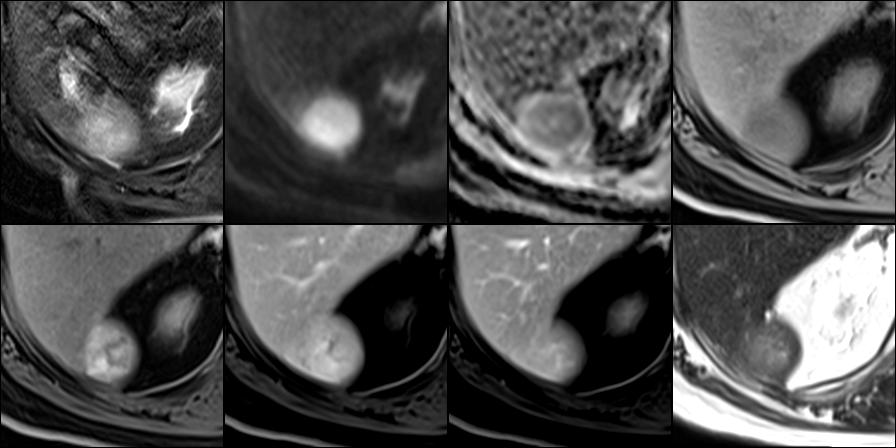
MRI abdomen, liver protocol with gadolinium, eight enlarged views of one part of the liver in one picture.
Tiles from left to right. Upper row: fat-suppressed T2; high-b DWI; ADC map; pre-contrast T1. Lower row: arterial phase; portal venous phase; delayed phase; T2 HASTE.
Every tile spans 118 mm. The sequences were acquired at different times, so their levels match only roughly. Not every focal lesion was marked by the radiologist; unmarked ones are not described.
A 5.0 cm mass in segments VI and VII is seen. It is hyperintense on T2. It is much brighter than the liver on high b-value diffusion. It is visible on the ADC map. It is darker than the liver on pre-contrast T1. It enhances more than the liver in the arterial phase. It remains hyperintense to the liver in the portal venous phase without washout. It has nearly the same signal as the liver in the delayed phase. The radiologist also recorded an enhancing capsule. These views pass off its widest part.
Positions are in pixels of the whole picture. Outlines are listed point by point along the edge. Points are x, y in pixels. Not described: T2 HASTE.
Outline of the mass on the arterial phase tile: 104,321 119,323 134,335 134,371 131,376 124,379 100,379 88,374 85,369 87,367 83,360 85,338 94,326. Outline of the mass on the high-b DWI tile: 326,94 342,97 359,109 359,135 356,141 347,148 320,146 303,129 305,110 310,104. Major LI-RADS features recorded: arterial phase hyperenhancement and an enhancing capsule. Also recorded: necrosis. LI-RADS LR-5. HCC by imaging criteria.